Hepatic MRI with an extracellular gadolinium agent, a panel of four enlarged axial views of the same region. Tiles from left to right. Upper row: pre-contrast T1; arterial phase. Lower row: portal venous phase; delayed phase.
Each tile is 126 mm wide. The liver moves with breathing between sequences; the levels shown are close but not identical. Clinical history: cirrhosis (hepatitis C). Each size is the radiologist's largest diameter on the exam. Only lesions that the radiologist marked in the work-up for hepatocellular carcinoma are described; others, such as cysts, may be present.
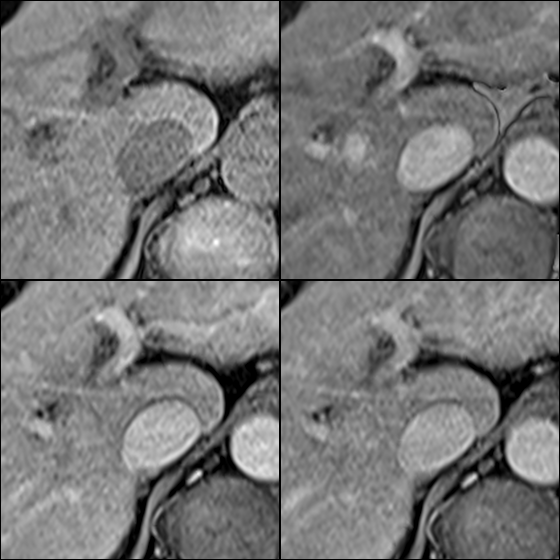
- Findings: This image shows a 21 mm observation in segment 6. It enhances more than the liver in the arterial phase. It is about isointense to the liver in the portal venous phase. It is about isointense to the liver in the delayed phase and is bordered by an enhancing capsule. It has no correlate on pre-contrast T1. The radiologist also recorded washout, which is at most subtle on these views.
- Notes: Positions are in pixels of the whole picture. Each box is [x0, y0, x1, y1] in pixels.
- Position: Position of the observation on the arterial phase tile: [346, 122, 381, 166].
- Impression: Observation of 21 mm in segment 6. LI-RADS LR-5. Biopsy showed well differentiated hepatocellular carcinoma.